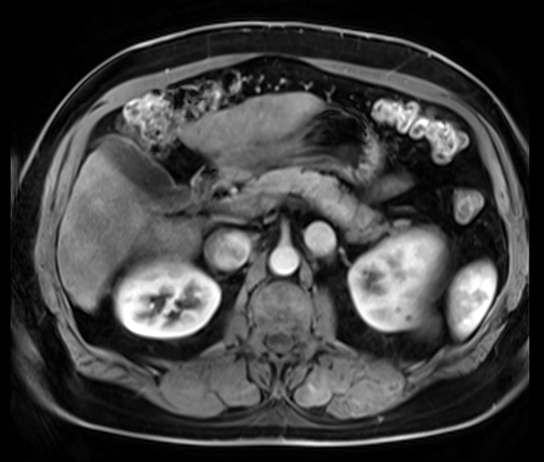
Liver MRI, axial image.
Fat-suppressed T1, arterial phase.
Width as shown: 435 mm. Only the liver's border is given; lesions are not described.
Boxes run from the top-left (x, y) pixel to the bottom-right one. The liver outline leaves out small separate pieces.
The liver lies within (61, 153) to (196, 309). A separate part of the liver in this plane: (178, 95) to (321, 148).